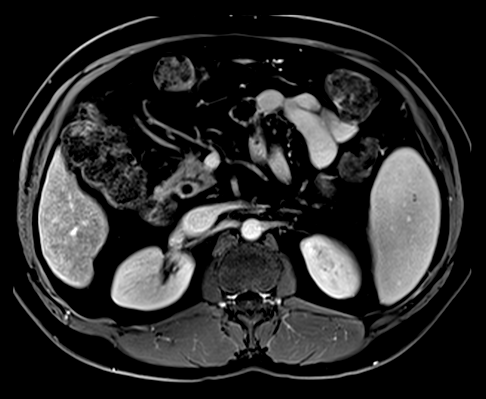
MRI of the liver, axial image.
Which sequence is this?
T1 fat-sat after contrast, delayed phase.
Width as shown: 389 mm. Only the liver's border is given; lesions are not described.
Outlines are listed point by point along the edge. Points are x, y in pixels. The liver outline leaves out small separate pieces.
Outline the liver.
The liver's border passes through (56, 150) (74, 181) (99, 207) (105, 224) (105, 239) (95, 251) (92, 258) (92, 273) (89, 278) (89, 282) (84, 287) (74, 287) (58, 278) (50, 269) (37, 245) (35, 220) (37, 218) (38, 192).